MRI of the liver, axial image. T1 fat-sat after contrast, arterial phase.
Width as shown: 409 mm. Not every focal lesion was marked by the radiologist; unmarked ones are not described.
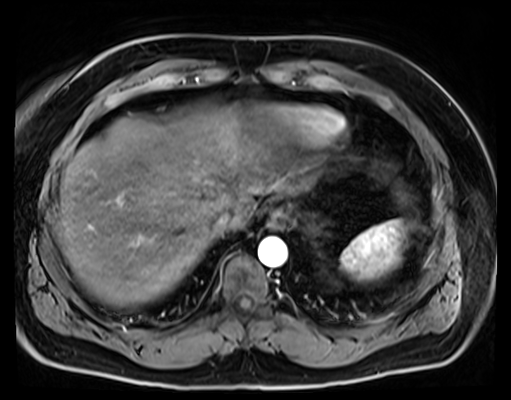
This patient had no HCC. No cirrhosis was recorded.
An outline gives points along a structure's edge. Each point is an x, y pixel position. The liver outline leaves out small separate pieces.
The liver's border passes through 218,106 227,106 229,108 242,133 259,149 264,158 261,186 258,190 251,191 248,194 252,204 251,208 233,228 231,228 231,223 234,217 233,210 226,210 217,216 207,228 212,239 205,246 196,260 154,297 131,302 111,302 100,297 81,280 67,242 67,223 73,194 74,169 80,156 125,118 140,117 154,122 164,123 190,113.